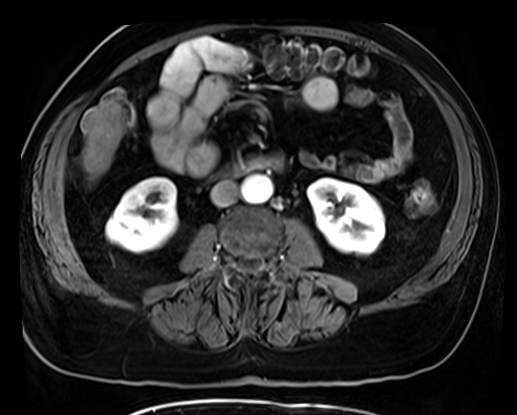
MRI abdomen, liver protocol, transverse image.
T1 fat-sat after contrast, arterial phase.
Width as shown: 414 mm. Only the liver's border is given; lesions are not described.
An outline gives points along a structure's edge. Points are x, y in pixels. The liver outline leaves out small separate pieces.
Liver outline: 116,102 118,102 122,119 121,137 115,146 113,155 106,170 93,179 86,169 84,160 87,141 97,120.